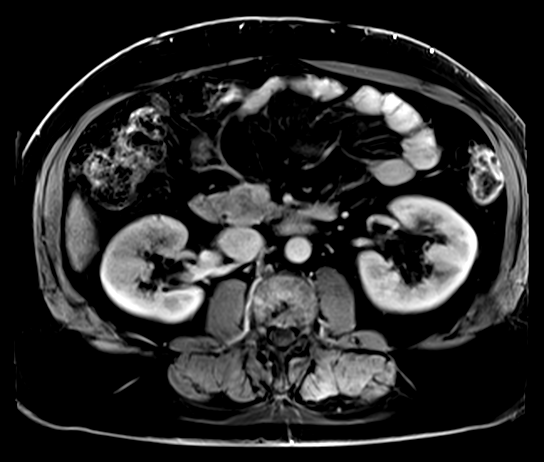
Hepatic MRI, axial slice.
T1 fat-sat after contrast, portal venous phase.
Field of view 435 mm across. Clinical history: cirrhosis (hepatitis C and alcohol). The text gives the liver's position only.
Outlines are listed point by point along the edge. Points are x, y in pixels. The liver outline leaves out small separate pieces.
The liver's border passes through 76,197 78,197 80,204 83,207 95,238 95,247 93,251 79,268 71,258 69,248 69,215.